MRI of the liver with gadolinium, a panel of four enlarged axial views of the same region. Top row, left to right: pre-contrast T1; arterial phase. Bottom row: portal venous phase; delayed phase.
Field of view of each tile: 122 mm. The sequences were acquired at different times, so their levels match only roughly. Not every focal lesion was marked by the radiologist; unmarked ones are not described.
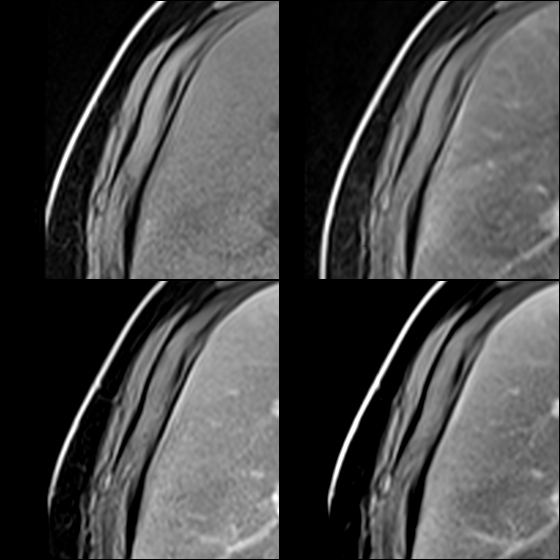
- Impression: No hepatocellular carcinoma was diagnosed in this patient. Background: cirrhosis.